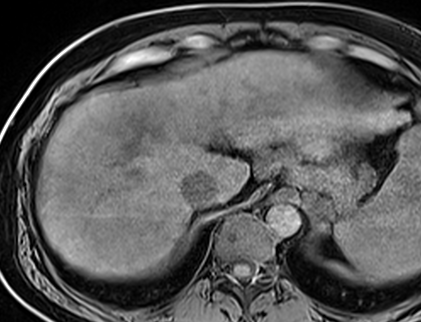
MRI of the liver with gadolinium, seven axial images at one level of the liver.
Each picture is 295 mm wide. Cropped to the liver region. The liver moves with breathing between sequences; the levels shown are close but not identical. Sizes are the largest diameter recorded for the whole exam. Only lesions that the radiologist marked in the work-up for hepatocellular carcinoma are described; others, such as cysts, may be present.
Image 1: Unenhanced T1 fat-sat. A 3.7 cm lesion in segment II is about isointense to the liver on pre-contrast T1.
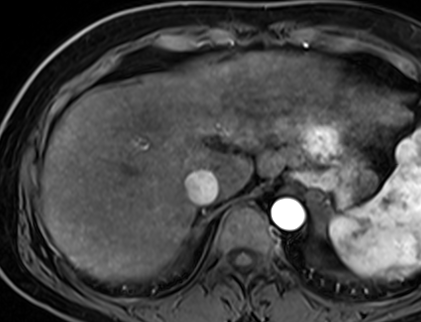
Image 2: Fat-suppressed T1, arterial phase. The lesion in segment II is hyperenhancing in the arterial phase.
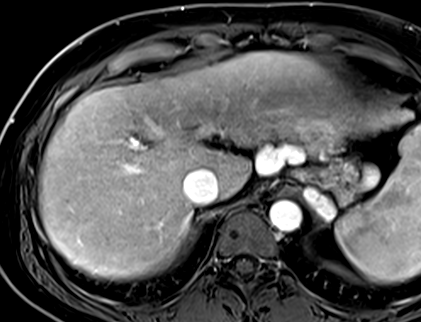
Image 3: Portal venous phase T1 with fat suppression. The lesion in segment II is brighter than the liver in the portal venous phase and has no enhancing capsule.
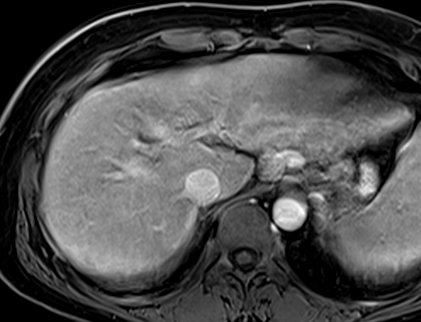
Image 4: Fat-suppressed T1, delayed phase. The lesion in segment II is brighter than the liver in the delayed phase.
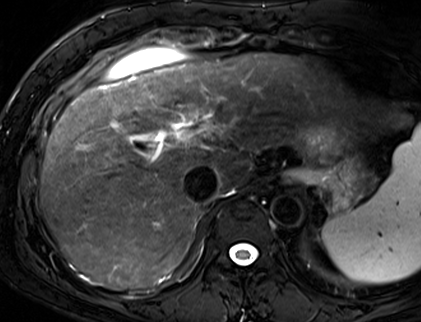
Image 5: T2 with fat suppression. The lesion in segment II is brighter than the liver on T2.
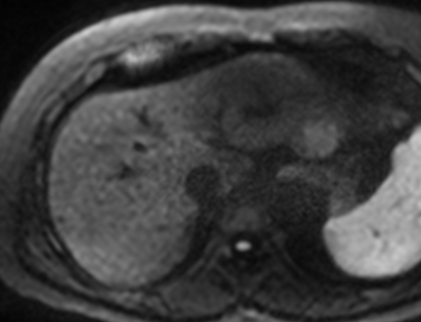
Image 6: Diffusion-weighted, high b-value (b = 800). The lesion in segment II is hyperintense on high b-value diffusion.
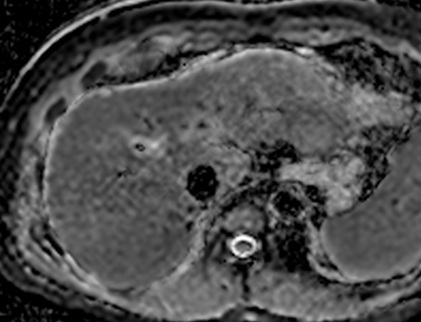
Image 7: ADC map. The lesion in segment II is visible on the ADC map.
- Findings: Washout was recorded for this lesion but is not obvious on these images.
- Impression: 3.7 cm lesion in segment II. Major features: arterial phase hyperenhancement and washout. LI-RADS category LR-5 (definitely HCC). HCC by imaging criteria. Another marked finding is a 9 mm segment VIII lesion (LR-4, presumed dysplastic nodule).